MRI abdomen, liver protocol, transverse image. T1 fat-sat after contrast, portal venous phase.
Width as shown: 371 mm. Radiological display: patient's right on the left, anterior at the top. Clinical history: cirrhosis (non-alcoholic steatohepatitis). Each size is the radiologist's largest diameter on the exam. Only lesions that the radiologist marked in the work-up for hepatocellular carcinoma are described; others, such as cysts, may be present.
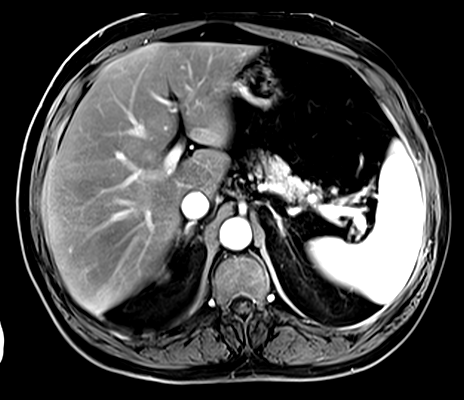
No HCC was found on this exam.